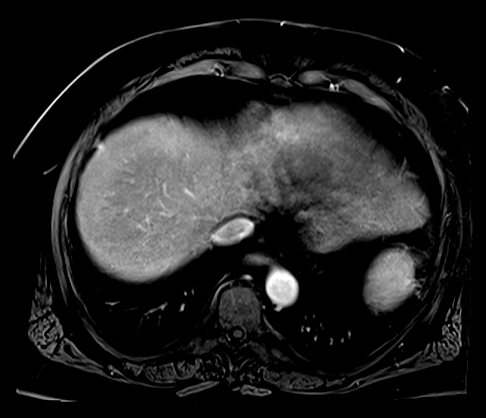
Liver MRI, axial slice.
Fat-suppressed T1, portal venous phase.
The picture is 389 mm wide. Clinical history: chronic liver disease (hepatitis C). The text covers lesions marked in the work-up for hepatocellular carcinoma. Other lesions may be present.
This patient had no HCC.
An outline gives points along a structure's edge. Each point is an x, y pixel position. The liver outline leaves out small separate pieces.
The liver's border passes through 290,110 325,111 340,117 351,127 357,130 378,152 386,165 416,190 425,207 425,213 422,219 413,227 407,227 394,232 361,236 359,238 340,242 330,247 318,247 308,237 307,221 305,218 301,214 289,208 273,208 261,214 255,214 248,211 236,211 216,220 208,228 205,234 208,246 204,250 189,259 180,267 149,281 137,281 135,279 125,278 112,273 99,262 89,250 78,221 78,190 93,157 121,129 148,117 163,115 175,118 193,126 204,127 212,132 230,132 232,130 242,130 248,127 257,126.